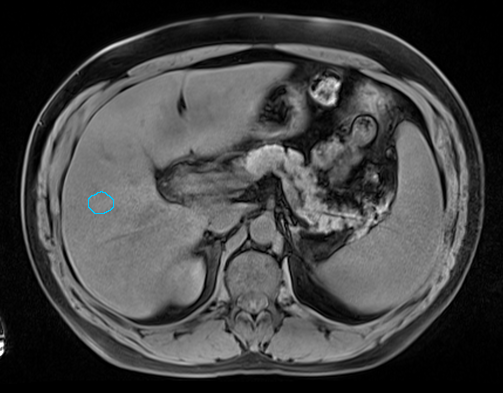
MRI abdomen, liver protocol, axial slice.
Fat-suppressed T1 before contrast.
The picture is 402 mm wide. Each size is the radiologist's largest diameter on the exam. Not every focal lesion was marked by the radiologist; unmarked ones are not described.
Description: There is a 24 mm segment 5 lesion. It is slightly brighter than the liver on pre-contrast T1. This slice passes off its center.
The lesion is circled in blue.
Conclusion: Reading of the full exam: LR-3, intermediate probability of malignancy. Recorded as a presumed dysplastic nodule; not diagnosed as HCC.